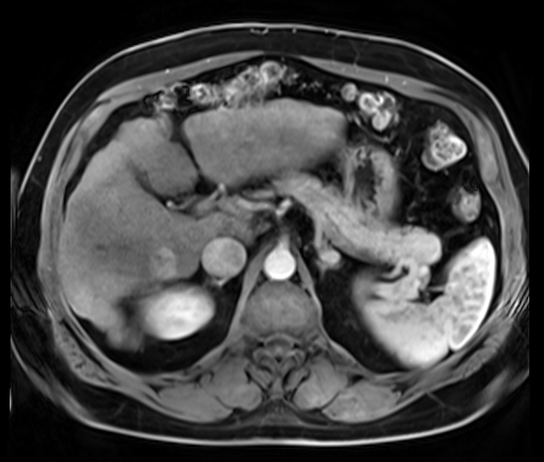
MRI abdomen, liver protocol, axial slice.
Arterial phase T1 with fat suppression.
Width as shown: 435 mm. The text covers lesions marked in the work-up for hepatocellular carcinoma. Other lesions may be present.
Findings: 32 mm segment 6 observation. It shows arterial phase hyperenhancement.
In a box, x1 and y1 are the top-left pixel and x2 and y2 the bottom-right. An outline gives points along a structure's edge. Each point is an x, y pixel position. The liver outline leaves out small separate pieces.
The observation lies within x1=150 y1=248 x2=176 y2=278.
Summary: On the whole exam it was read as LI-RADS category LR-5 (definitely HCC). HCC by imaging criteria.
The liver's border passes through 161,120 165,120 168,127 165,144 170,146 179,144 183,148 195,174 195,185 187,191 164,193 153,186 143,168 136,170 137,183 148,192 154,201 168,206 174,217 183,218 196,224 212,216 228,217 247,228 251,234 251,242 241,241 231,234 214,233 201,246 196,258 196,266 187,277 165,282 151,288 127,291 115,302 119,309 120,321 115,324 104,325 75,309 65,285 62,271 62,254 70,217 71,195 86,175 89,164 122,135 126,125 135,124 139,121 146,121 151,124. A separate part of the liver in this plane: 276,102 295,102 306,108 336,113 340,116 342,121 342,138 340,142 327,154 310,163 290,167 277,167 271,172 255,175 241,183 228,183 225,181 213,180 200,166 196,147 186,132 185,127 188,121 214,113 232,114 238,112 262,112.